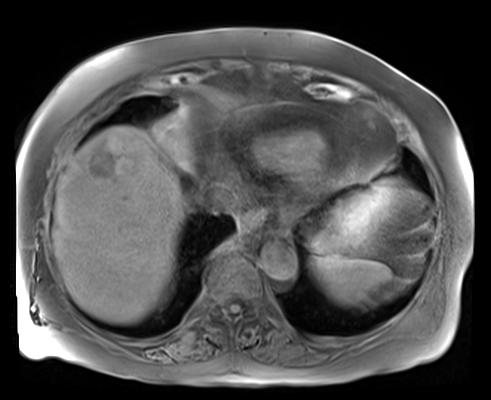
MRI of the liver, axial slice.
Fat-suppressed T1 before contrast.
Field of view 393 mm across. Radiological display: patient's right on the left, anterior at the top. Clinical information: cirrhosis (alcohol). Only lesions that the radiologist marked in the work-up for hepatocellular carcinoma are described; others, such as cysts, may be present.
Mass of 5.7 cm in segment VIII. It has nearly the same signal as the liver on pre-contrast T1.